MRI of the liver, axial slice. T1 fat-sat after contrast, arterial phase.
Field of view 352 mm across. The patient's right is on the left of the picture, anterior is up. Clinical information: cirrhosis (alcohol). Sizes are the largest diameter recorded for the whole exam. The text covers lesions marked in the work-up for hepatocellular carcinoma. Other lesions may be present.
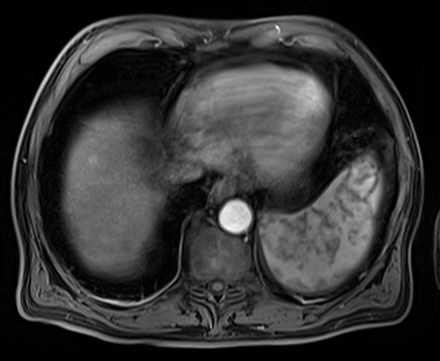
There is a 9 mm segment 8 lesion. It enhances more than the liver in the arterial phase.